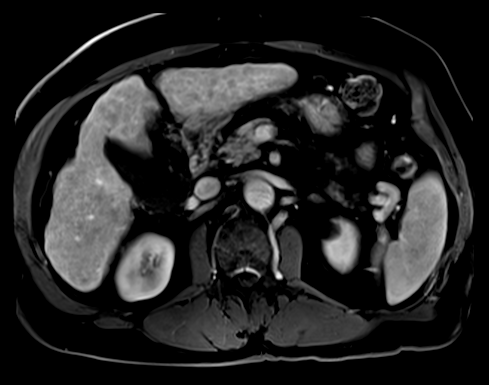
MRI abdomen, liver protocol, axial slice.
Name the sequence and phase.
Delayed phase T1 with fat suppression.
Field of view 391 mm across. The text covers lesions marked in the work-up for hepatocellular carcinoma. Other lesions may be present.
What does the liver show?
A lesion of 45 mm in segment IV is seen. It is partly darker than the liver in the delayed phase (subtle washout).
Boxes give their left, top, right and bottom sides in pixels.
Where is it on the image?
Position of the lesion: left=96, top=99, right=134, bottom=135.
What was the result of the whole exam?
With all sequences, the radiologist's category is LI-RADS LR-5. HCC by imaging criteria.